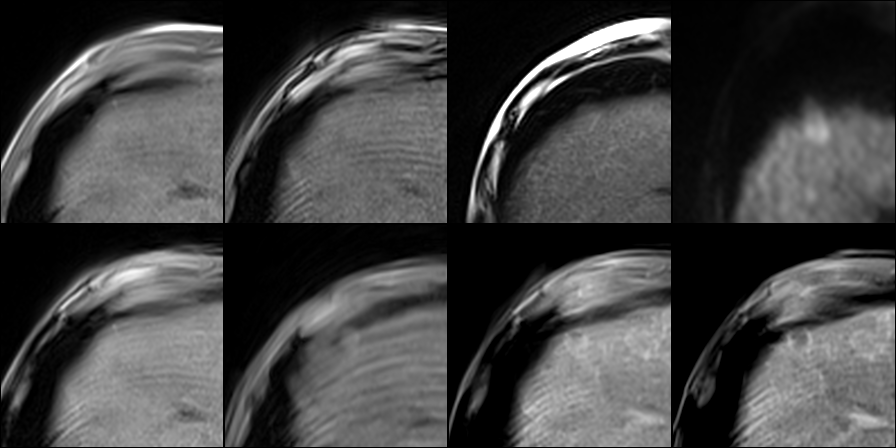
MRI abdomen, liver protocol with gadolinium, a panel of eight enlarged axial views of the same region.
Top row, left to right: in-phase T1; opposed-phase T1; fat-suppressed T2; high-b DWI. Bottom row: pre-contrast T1; arterial phase; portal venous phase; delayed phase.
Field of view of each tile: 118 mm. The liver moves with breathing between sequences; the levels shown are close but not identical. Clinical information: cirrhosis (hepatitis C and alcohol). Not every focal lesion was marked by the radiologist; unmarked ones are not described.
FINDINGS: This image shows a 17 mm observation in segment 8. It is hyperintense in the arterial phase. It is partly darker than the liver in the portal venous phase (subtle washout). It is darker than the liver in the delayed phase (washout). It has no correlate on T2 or on pre-contrast T1. An enhancing capsule was recorded for this lesion. It is cut away from its widest part on these views.
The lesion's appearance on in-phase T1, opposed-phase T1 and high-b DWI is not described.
Summary: 17 mm observation in segment 8. Major LI-RADS features recorded: arterial phase hyperenhancement, washout and an enhancing capsule. LR-5, definitely HCC. HCC by imaging criteria.